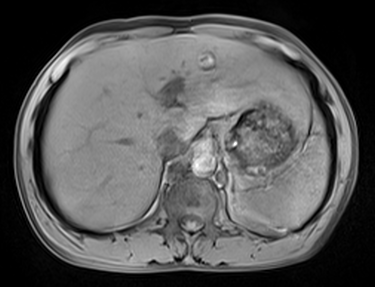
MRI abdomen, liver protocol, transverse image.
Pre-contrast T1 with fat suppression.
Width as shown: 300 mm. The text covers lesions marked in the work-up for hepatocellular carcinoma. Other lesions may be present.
FINDINGS: An 18 mm segment II observation is seen. It is mildly hyperintense on pre-contrast T1.
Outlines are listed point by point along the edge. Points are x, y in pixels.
The outline of the observation runs through (205, 50) (210, 51) (215, 57) (214, 67) (208, 70) (205, 70) (197, 62) (199, 54).
Summary: On the whole exam it was read as LR-5 (definitely HCC). HCC by imaging criteria.